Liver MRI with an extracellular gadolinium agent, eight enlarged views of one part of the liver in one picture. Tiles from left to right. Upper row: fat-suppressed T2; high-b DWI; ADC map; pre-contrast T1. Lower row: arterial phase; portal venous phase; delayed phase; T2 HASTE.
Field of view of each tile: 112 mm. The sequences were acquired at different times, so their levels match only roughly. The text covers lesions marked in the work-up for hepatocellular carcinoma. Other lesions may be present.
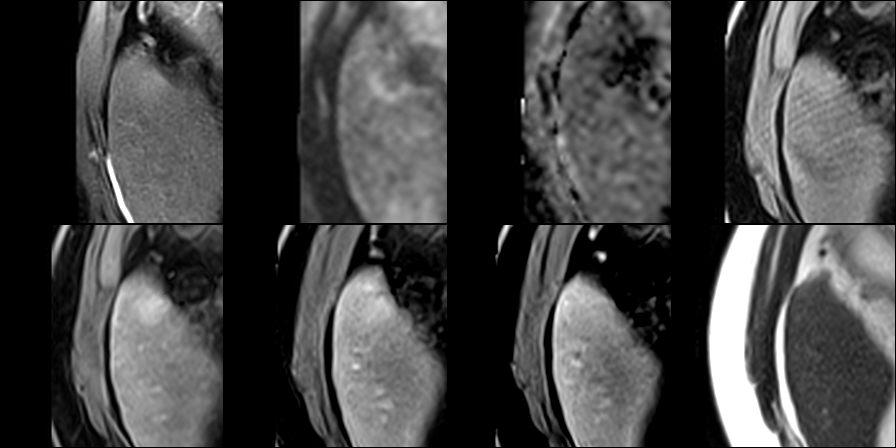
FINDINGS: This image shows an 18 mm nodule in segment V. It is slightly brighter than the liver on T2. It is hyperintense on high b-value diffusion. It is visible on pre-contrast T1. It is hyperenhancing in the arterial phase. It remains hyperintense to the liver in the portal venous phase without washout and has no enhancing capsule. It does not wash out in the delayed phase. It cannot be told from the liver on the ADC map.
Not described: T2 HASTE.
IMPRESSION: 18 mm segment V nodule. LI-RADS category LR-4 (probably HCC). The major features alone give LR-3; ancillary features allow a step up to LR-4. Recorded as a presumed dysplastic nodule; not diagnosed as HCC.